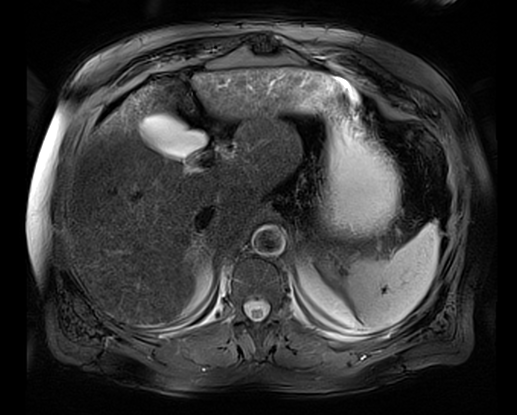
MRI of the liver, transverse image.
T2 with fat suppression.
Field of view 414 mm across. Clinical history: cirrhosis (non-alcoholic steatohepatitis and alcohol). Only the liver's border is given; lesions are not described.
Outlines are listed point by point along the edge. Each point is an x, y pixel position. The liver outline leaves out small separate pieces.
Liver outline: 265,70 321,75 321,87 303,104 270,111 270,121 287,126 300,142 297,163 279,183 259,197 247,218 231,237 220,241 219,219 222,209 217,203 203,205 192,216 183,248 186,296 171,314 163,319 142,320 120,313 98,298 89,288 77,264 72,244 72,195 86,147 98,129 134,93 157,87 164,97 164,104 155,109 140,110 137,114 140,143 161,163 175,166 182,181 205,177 237,154 237,136 245,121 242,118 225,119 213,115 191,80 202,73.